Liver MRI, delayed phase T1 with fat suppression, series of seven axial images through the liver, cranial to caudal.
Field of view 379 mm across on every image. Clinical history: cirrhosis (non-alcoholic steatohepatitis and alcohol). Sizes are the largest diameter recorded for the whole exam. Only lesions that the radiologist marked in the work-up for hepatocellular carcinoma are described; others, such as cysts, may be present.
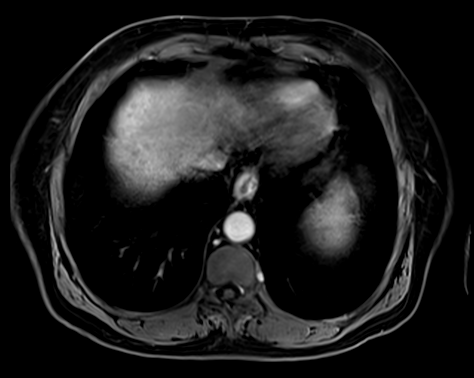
Image 1 of 7
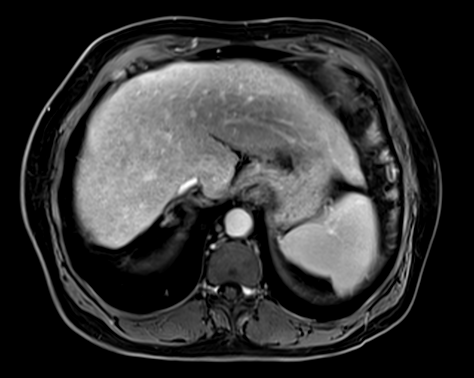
Image 2 of 7
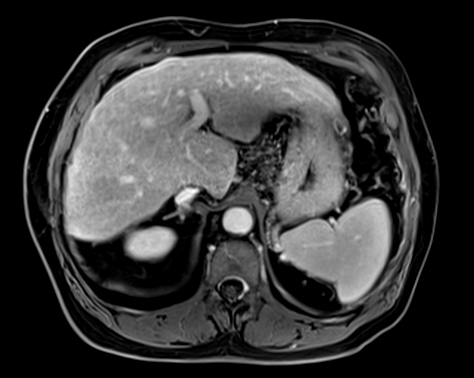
Image 3 of 7: A 63 mm lesion in segments V, VI, VII and VIII does not wash out in the delayed phase and shows no capsule.
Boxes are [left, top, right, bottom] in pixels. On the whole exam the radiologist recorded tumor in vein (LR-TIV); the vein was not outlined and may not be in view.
Position of the lesion: [71, 147, 101, 184].
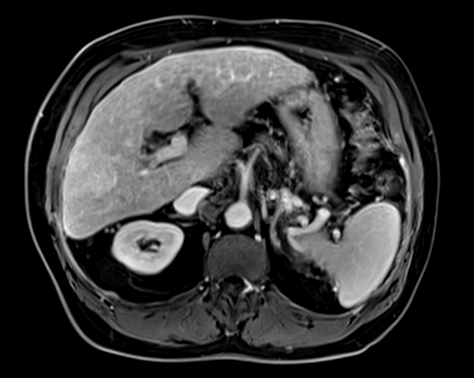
Image 4 of 7: The lesion is seen again. Position of the lesion: [65, 135, 114, 201].
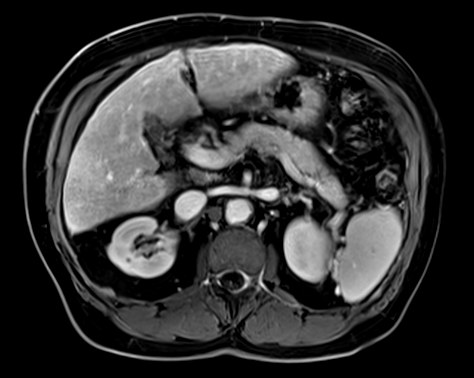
Image 5 of 7: The lesion is seen again. Bounding box of the lesion: [65, 153, 107, 193].
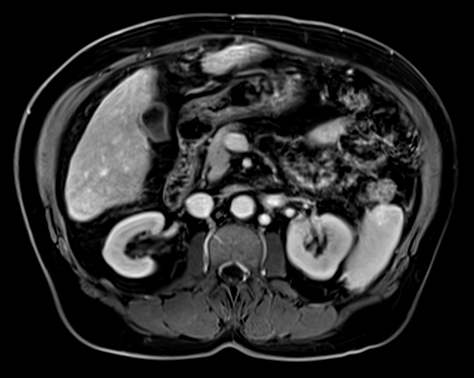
Image 6 of 7
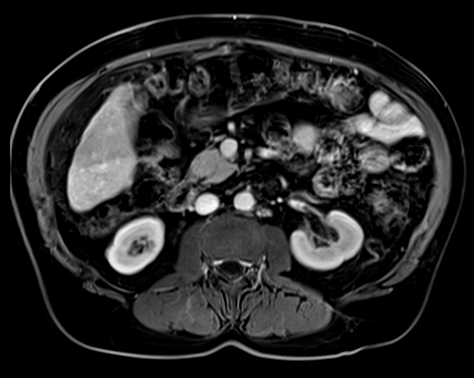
Image 7 of 7
Conclusion: One lesion marked on this exam: lesion of 63 mm in segments V, VI, VII and VIII, biopsy-proven HCC. Background liver as recorded for the exam: extensive cirrhotic distortion, a nodular contour and varices as a sign of portal hypertension.